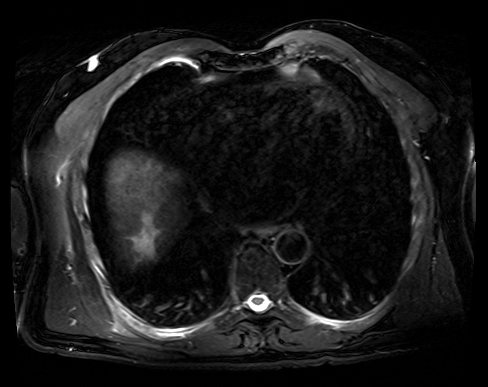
MRI of the liver, T2 with fat suppression, series of seven axial images through the liver, cranial to caudal.
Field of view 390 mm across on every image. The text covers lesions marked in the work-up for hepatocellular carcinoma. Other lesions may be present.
Image 1
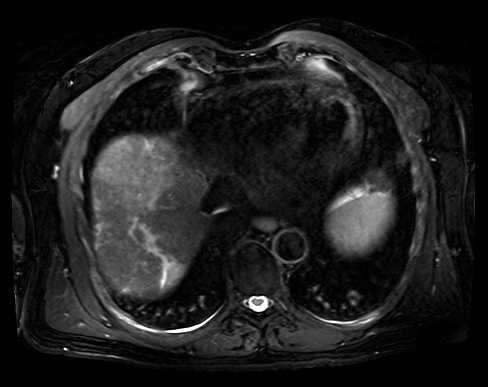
Image 2: A 70 mm segment VIII lesion is hyperintense on T2.
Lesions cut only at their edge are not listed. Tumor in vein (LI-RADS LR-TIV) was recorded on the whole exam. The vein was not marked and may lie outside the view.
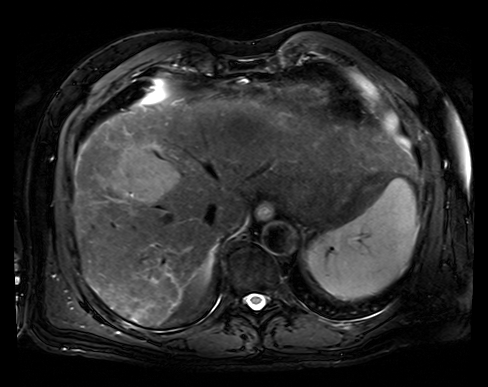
Image 3: The lesion is seen again.
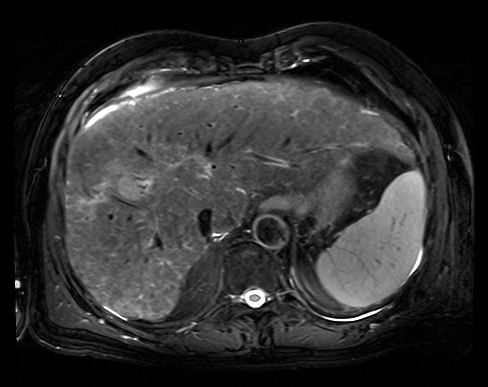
Image 4
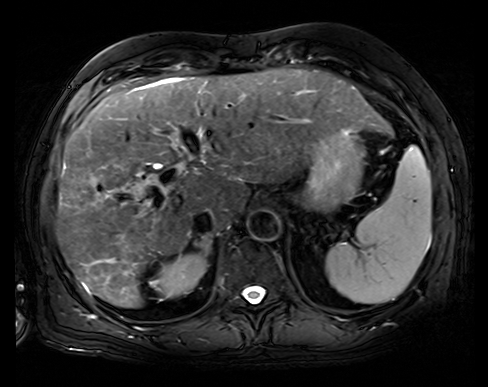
Image 5
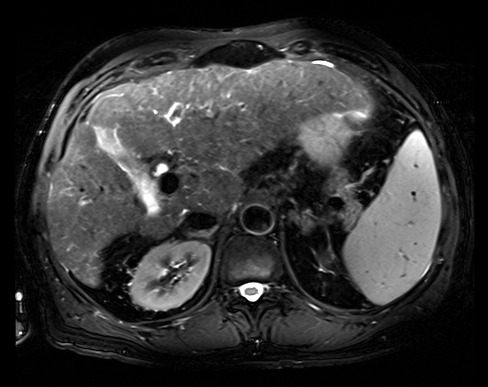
Image 6
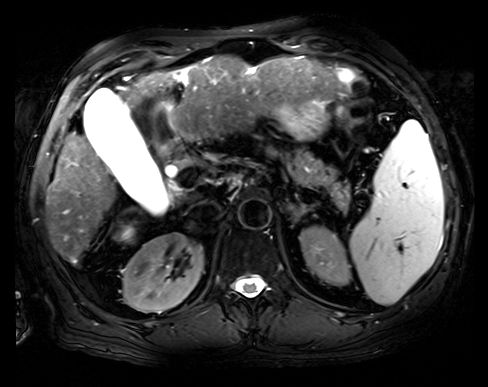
Image 7
Impression: One lesion marked on this exam: 70 mm lesion in segment VIII, recorded as HCC. Infiltrative tumor, beyond early stage by the Barcelona criteria. Known cirrhosis. The radiologist recorded moderate cirrhotic distortion.